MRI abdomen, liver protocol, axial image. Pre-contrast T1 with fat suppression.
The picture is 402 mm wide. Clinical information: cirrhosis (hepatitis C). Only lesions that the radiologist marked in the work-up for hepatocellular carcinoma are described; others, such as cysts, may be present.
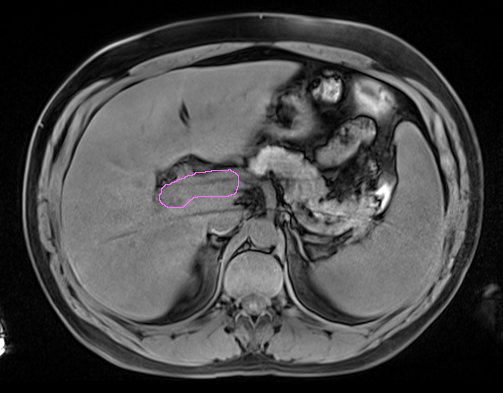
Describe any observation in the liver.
There is a mass of 70 mm in segment 1. It has low signal on pre-contrast T1. This slice passes off its center.
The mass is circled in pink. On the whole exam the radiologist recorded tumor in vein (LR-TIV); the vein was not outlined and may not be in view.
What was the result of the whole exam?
Recorded diagnosis: HCC.